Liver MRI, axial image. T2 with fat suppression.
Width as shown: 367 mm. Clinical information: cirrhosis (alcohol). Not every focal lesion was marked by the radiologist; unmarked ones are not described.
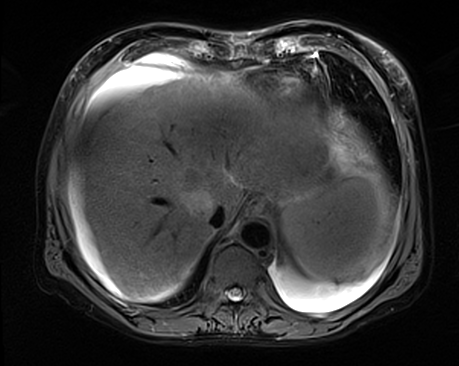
FINDINGS: A 28 mm observation in segment VIII is seen. It is mildly hyperintense on T2. There is a 24 mm observation in segment VIII. It is darker than the liver on T2.
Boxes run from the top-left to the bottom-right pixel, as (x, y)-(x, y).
The 28 mm observation in segment VIII lies within (181, 191)-(212, 221). Bounding box of the 24 mm observation in segment VIII: (185, 169)-(203, 189).
Summary: Whole exam. The 28 mm observation in segment VIII: LR-5, biopsy-proven HCC. The 24 mm observation in segment VIII: LR-5, biopsy-proven HCC.